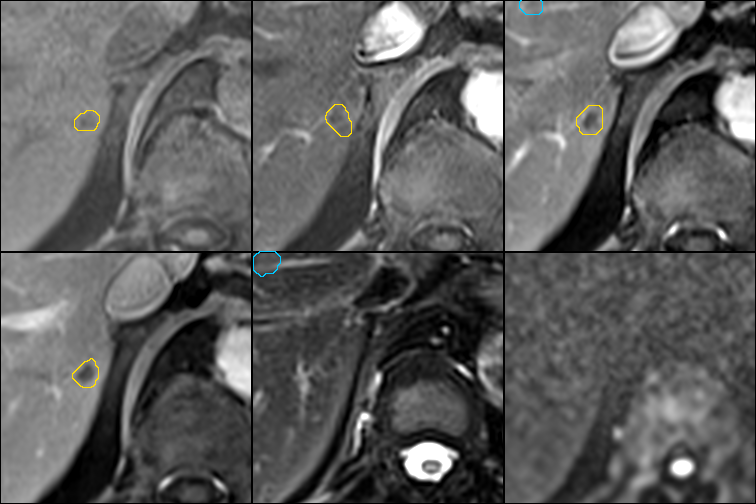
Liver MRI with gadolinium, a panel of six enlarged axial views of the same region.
Tiles from left to right. Upper row: pre-contrast T1; arterial phase; portal venous phase. Lower row: delayed phase; fat-suppressed T2; high-b DWI.
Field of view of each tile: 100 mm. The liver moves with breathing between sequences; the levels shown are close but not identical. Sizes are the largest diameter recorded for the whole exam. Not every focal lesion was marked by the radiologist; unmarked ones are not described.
FINDINGS: A 12 mm segment VI nodule is seen. It can be seen on pre-contrast T1. It has nearly the same signal as the liver in the arterial phase. It shows washout in the portal venous phase and has an enhancing capsule. It shows washout in the delayed phase. It cannot be told from the liver on high b-value diffusion. Arterial phase hyperenhancement was recorded for this lesion but is not obvious on these views.
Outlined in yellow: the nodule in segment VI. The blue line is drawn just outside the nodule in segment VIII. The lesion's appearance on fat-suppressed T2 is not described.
IMPRESSION: 12 mm nodule in segment VI. Further features on the exam: fat in the lesion. LI-RADS category LR-5 (definitely HCC). Diagnosed as hepatocellular carcinoma on imaging. A further 13 mm segment VIII nodule is also in view (LR-5, HCC by imaging).